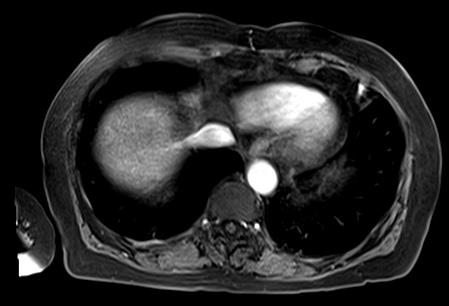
MRI of the liver, axial slice.
T1 fat-sat after contrast, portal venous phase.
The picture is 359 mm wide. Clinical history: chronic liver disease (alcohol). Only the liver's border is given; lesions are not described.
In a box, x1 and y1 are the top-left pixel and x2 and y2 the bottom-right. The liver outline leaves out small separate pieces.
Bounding box of the liver: x1=95 y1=88 x2=233 y2=214.